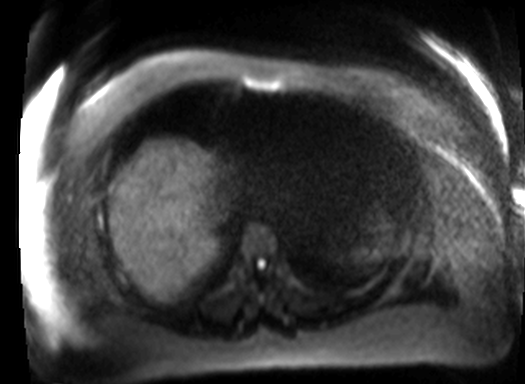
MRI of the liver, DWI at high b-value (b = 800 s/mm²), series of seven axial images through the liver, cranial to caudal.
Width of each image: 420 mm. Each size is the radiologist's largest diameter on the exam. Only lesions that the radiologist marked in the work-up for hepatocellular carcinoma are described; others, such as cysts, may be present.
Image 1 of 7
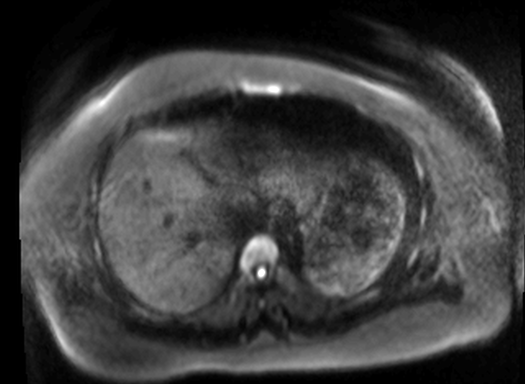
Image 2 of 7
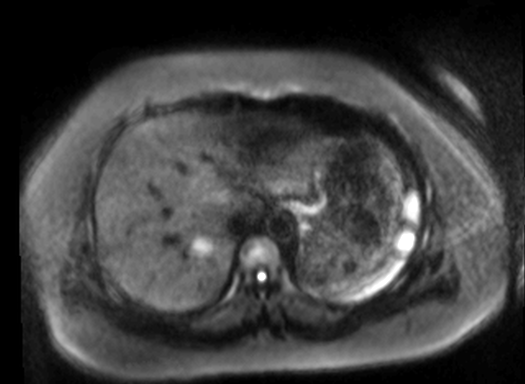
Image 3 of 7: A 21 mm nodule in segment 7 is brighter than the liver on high b-value diffusion.
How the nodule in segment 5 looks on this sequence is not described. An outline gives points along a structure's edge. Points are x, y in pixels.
The outline of the nodule in segment 7 runs through (195, 238) (205, 238) (210, 240) (210, 252) (207, 255) (195, 255) (192, 252) (192, 241).
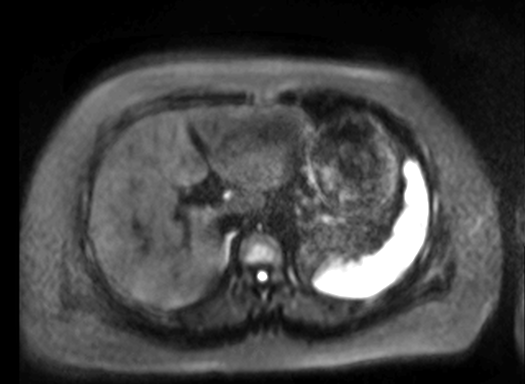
Image 4 of 7
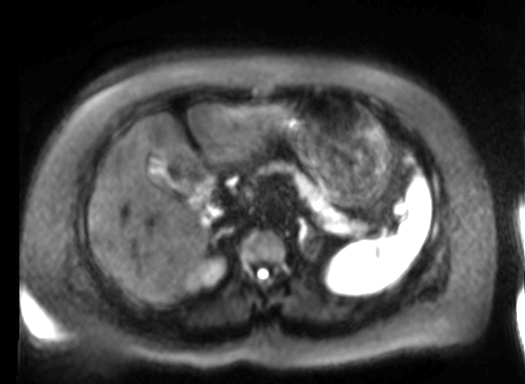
Image 5 of 7
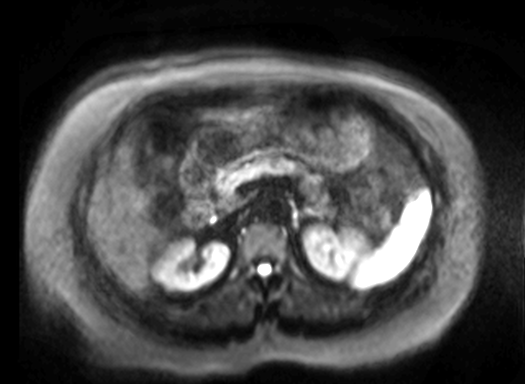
Image 6 of 7
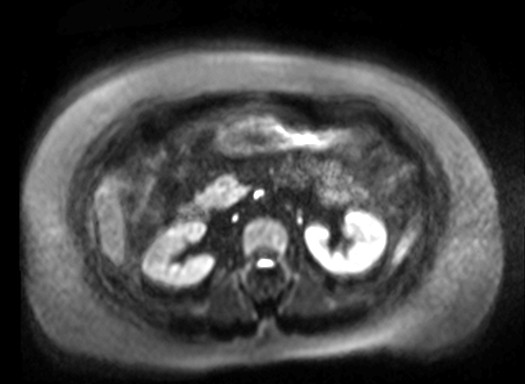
Image 7 of 7
- Impression: Two lesions marked on this exam: 14 mm segment 5 nodule, LR-2, hemangioma; 21 mm segment 7 nodule, LR-5, biopsy-proven HCC. Single tumor, early stage by the Barcelona criteria. No cirrhosis was recorded. The radiologist recorded no cirrhotic distortion.